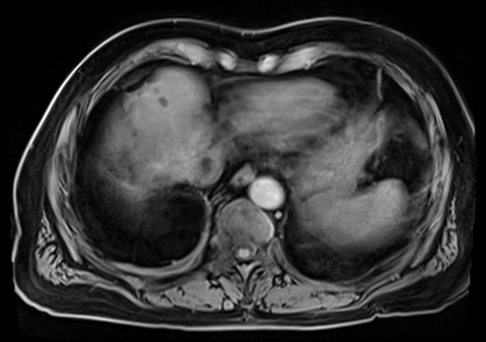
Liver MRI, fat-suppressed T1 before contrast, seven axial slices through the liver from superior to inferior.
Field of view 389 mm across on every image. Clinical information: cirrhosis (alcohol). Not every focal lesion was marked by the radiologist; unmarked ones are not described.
1.
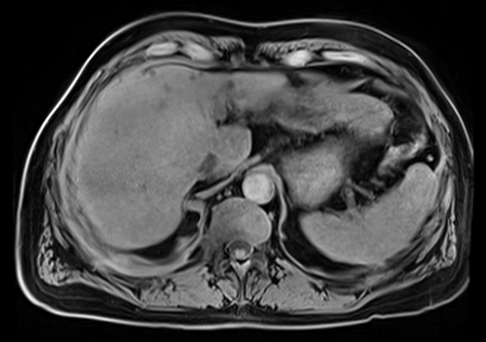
2.
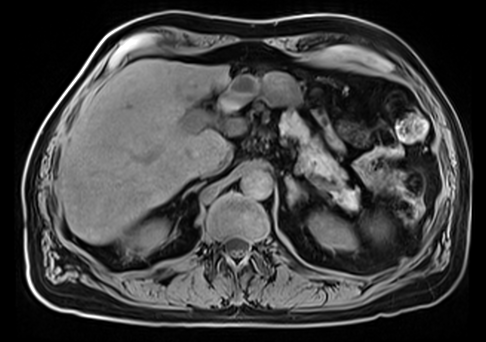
3.
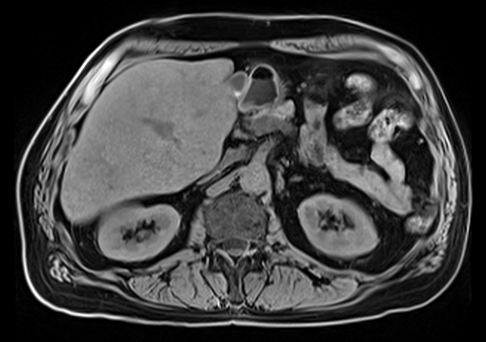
4.
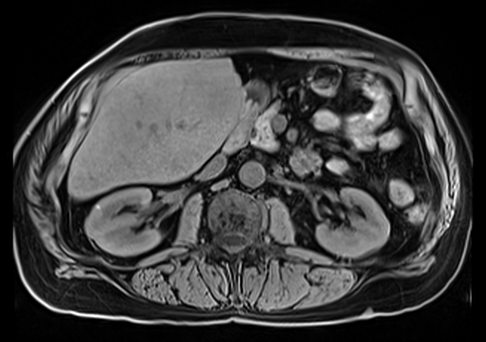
5.
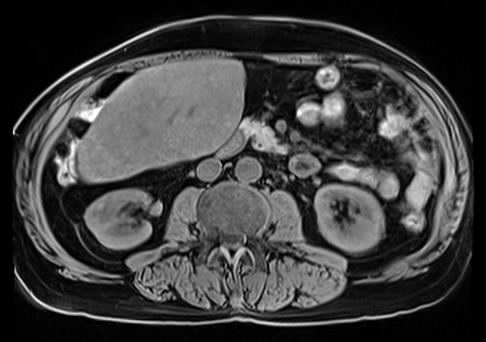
6.
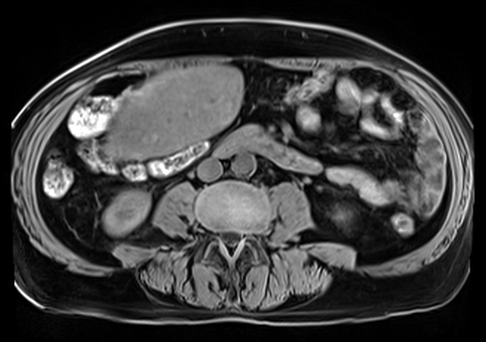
7.
{"impression": "No hepatocellular carcinoma was diagnosed in this patient."}